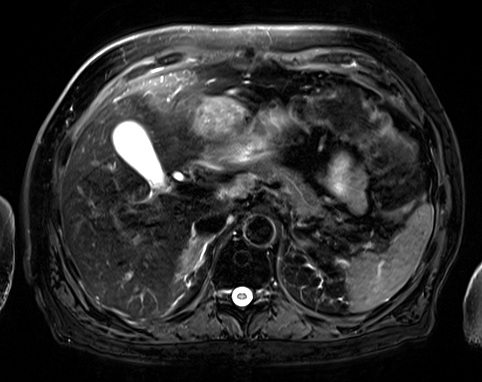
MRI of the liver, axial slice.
T2 with fat suppression.
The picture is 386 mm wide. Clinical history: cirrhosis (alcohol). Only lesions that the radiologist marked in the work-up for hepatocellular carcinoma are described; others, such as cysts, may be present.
FINDINGS: There is a lesion of 62 mm in segments 2 and 3. It is brighter than the liver on T2. This slice passes off its center.
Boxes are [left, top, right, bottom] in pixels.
The lesion lies within [195, 98, 243, 139].